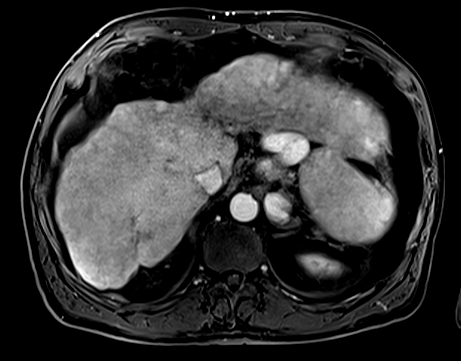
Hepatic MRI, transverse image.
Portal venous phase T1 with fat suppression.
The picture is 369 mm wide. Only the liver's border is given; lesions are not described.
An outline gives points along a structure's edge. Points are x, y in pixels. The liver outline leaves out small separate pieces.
Liver outline: 255,56 271,57 279,63 286,63 306,77 343,90 374,109 385,134 385,142 377,154 372,159 355,156 331,147 308,134 291,129 263,129 254,125 242,129 228,129 221,122 218,126 220,133 217,136 229,140 233,145 229,166 225,173 222,170 221,163 215,160 206,169 193,175 193,179 207,197 189,216 174,242 151,263 138,260 121,283 117,285 93,283 77,267 68,245 68,237 58,215 56,194 71,152 81,148 119,106 142,105 144,103 187,105 201,94 203,84 208,78 217,75 227,66.